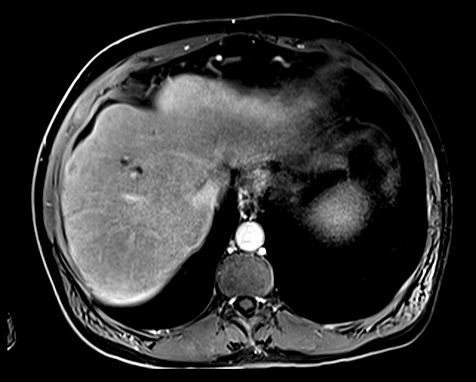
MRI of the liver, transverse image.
T1 fat-sat after contrast, delayed phase.
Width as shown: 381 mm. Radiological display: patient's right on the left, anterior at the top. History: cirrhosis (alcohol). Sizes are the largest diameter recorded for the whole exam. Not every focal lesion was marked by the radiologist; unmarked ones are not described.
This image shows a 15 mm observation in segment VIII. It is partly darker than the liver in the delayed phase (subtle washout) and is bordered by an enhancing capsule.
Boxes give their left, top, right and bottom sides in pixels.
Position of the observation: left=67, top=161, right=77, bottom=177.